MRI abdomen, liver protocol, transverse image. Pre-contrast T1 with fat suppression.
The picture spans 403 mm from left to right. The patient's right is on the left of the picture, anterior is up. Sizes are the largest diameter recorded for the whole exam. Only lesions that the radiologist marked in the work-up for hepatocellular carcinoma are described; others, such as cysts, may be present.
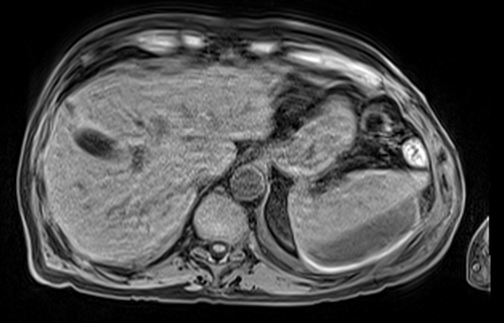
Findings: Lesion of 3.5 cm in segment 7. It is about isointense to the liver on pre-contrast T1. This slice passes off its center.
Impression: With all sequences, the radiologist's category is LI-RADS LR-5. Biopsy showed well differentiated hepatocellular carcinoma.